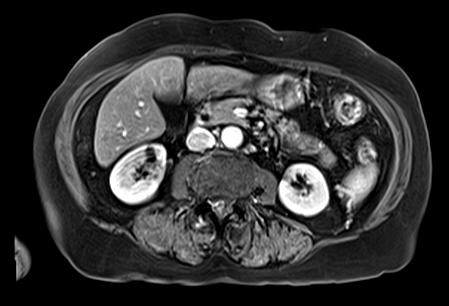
Liver MRI, axial slice.
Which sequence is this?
Portal venous phase T1 with fat suppression.
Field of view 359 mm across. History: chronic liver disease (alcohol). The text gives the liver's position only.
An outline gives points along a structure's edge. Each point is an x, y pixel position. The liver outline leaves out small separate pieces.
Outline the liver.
The liver's border passes through 166,57 181,57 184,59 184,78 181,81 178,89 178,95 175,99 162,98 159,102 160,112 165,118 165,130 162,135 153,141 140,142 129,148 121,153 116,163 111,166 105,167 101,165 96,161 95,154 93,152 93,132 98,118 99,104 104,94 132,69 145,65 155,59 164,59. Another part of it: 195,66 235,68 245,80 227,86 217,87 209,92 189,95 187,87 188,80.